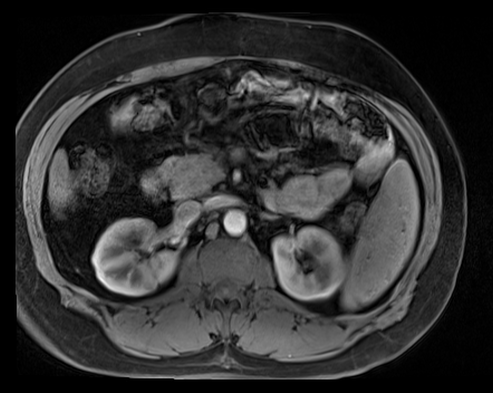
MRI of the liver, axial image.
Fat-suppressed T1, arterial phase.
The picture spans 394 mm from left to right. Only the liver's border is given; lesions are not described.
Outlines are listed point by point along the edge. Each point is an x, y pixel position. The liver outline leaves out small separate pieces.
Liver outline: (66, 151) (68, 155) (69, 184) (58, 208) (55, 208) (51, 196) (51, 163).